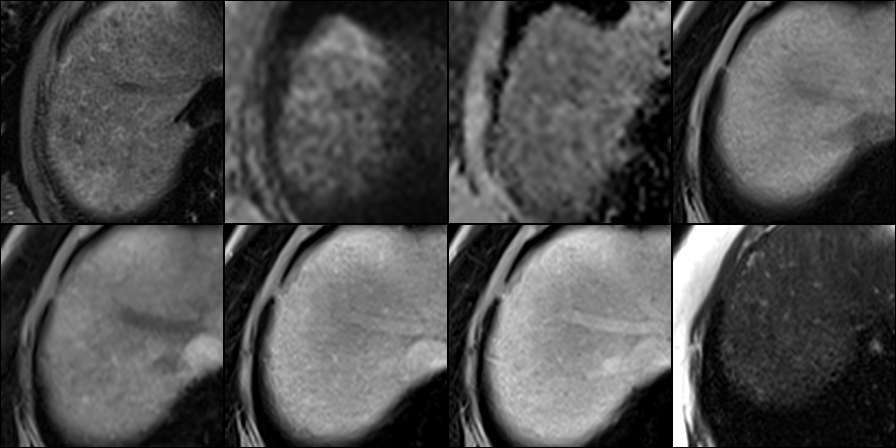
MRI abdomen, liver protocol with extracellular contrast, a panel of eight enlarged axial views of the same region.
Tiles from left to right. Upper row: fat-suppressed T2; high-b DWI; ADC map; pre-contrast T1. Lower row: arterial phase; portal venous phase; delayed phase; T2 HASTE.
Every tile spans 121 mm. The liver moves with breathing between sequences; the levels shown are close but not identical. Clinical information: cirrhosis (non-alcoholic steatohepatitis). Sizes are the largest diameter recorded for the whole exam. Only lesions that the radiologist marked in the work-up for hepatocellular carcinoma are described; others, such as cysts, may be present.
Description: A 13 mm lesion in segment VIII is seen. It is hyperenhancing in the arterial phase. It cannot be told from the liver on T2, on the ADC map, on pre-contrast T1, in the portal venous phase or in the delayed phase. It is small, is seen only after contrast and enhances in the arterial phase without washout, which fits nodule-like arterial phase hyperenhancement (NAPH).
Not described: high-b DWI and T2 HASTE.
Conclusion: 13 mm lesion in segment VIII. LI-RADS LR-3. Recorded as a presumed dysplastic nodule; not diagnosed as HCC.